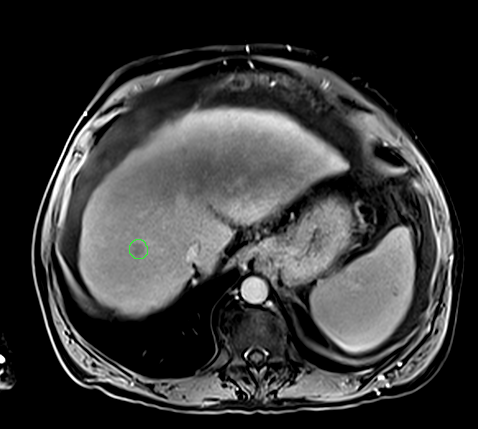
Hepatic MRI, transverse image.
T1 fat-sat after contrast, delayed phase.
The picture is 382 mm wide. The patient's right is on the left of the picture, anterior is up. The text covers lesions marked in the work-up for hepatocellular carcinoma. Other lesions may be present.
FINDINGS: This image shows an observation of 15 mm in segment 7. It washes out in the delayed phase. An enhancing capsule in the delayed phase was recorded for this lesion.
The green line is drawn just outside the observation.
Summary: On the whole exam it was read as LR-5 (definitely HCC). Biopsy showed moderately differentiated hepatocellular carcinoma.